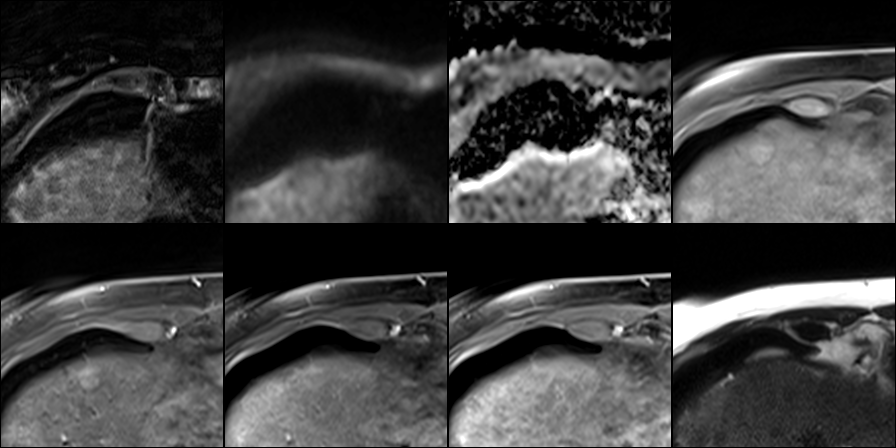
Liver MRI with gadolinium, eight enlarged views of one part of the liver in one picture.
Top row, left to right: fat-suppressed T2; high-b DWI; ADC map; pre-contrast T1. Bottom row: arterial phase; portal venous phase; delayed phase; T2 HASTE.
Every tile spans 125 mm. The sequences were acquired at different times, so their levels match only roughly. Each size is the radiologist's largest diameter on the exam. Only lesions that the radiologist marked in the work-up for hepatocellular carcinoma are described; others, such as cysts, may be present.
There is a lesion of 1.2 cm in segment 4. It is brighter than the liver on pre-contrast T1. It is hyperintense in the arterial phase. It has no correlate on T2, in the portal venous phase or in the delayed phase.
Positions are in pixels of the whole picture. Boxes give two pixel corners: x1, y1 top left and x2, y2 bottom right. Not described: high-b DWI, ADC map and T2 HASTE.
On the arterial phase tile, the lesion in segment 4 lies within x1=82 y1=376 x2=98 y2=389. LI-RADS category LR-3 (intermediate probability of malignancy). The radiologist's working diagnosis was a dysplastic nodule. Also in view: a lesion of 1.6 cm in segment 8 (LR-5, HCC by imaging).